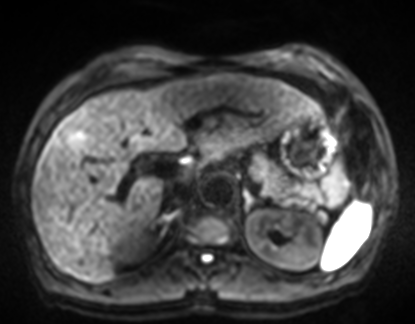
MRI of the liver, axial image.
DWI at high b-value (b = 800 s/mm²).
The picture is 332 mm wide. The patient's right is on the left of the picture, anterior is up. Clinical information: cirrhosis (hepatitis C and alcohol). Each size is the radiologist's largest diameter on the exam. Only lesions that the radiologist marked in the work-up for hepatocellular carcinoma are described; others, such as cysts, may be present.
FINDINGS: This image shows a 2.2 cm segment 5 nodule. It is hyperintense on high b-value diffusion.
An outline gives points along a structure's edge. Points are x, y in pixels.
Outline of the nodule: 77,132 83,132 85,134 85,144 79,152 74,152 70,147 68,138.
IMPRESSION: Reading of the full exam: LI-RADS category LR-5 (definitely HCC). Tissue diagnosis: poorly differentiated HCC.